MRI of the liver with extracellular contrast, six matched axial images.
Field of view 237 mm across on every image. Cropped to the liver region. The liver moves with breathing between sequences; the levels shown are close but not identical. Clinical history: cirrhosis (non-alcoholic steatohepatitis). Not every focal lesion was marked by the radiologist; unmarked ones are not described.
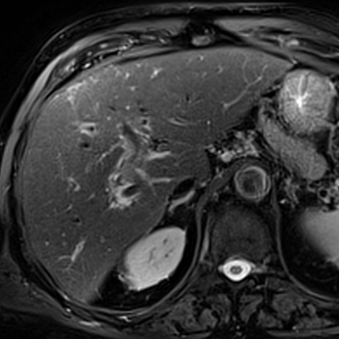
Image 1: T2 with fat suppression.
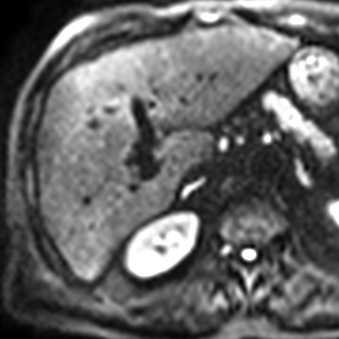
Image 2: Diffusion-weighted, high b-value (b = 800 s/mm²).
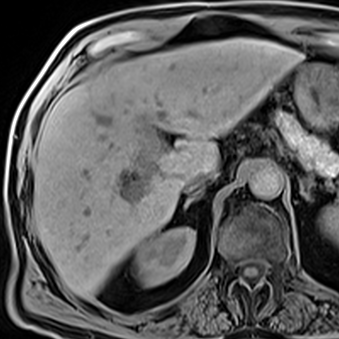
Image 3: Pre-contrast T1 with fat suppression.
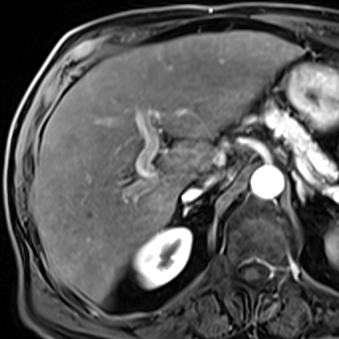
Image 4: Arterial phase T1 with fat suppression.
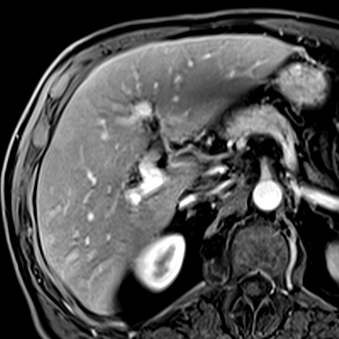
Image 5: Portal venous phase T1 with fat suppression.
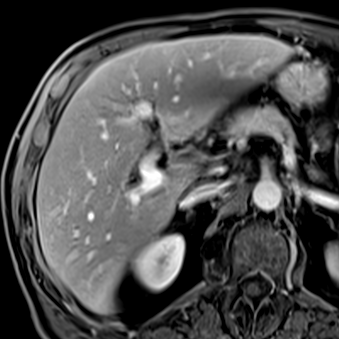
Image 6: Delayed phase T1 with fat suppression.
{"impression": "No hepatocellular carcinoma was diagnosed in this patient."}